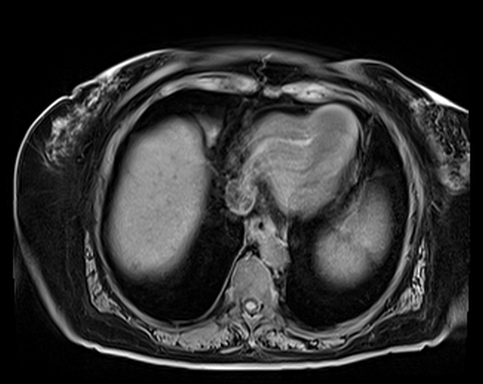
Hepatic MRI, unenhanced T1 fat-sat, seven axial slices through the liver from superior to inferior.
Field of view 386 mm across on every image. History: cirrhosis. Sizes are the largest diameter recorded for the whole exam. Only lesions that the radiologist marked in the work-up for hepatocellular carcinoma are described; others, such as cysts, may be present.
(1/7) An observation of 12 mm in segment 7 is darker than the liver on pre-contrast T1.
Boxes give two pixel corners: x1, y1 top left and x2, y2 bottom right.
The observation in segment 7 lies within x1=130 y1=260 x2=141 y2=272.
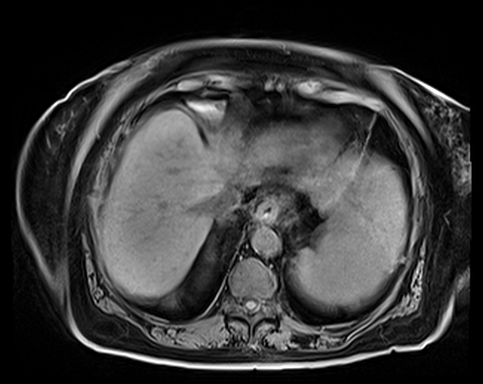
(2/7)
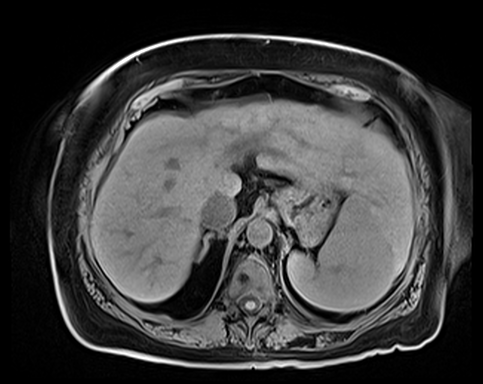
(3/7)
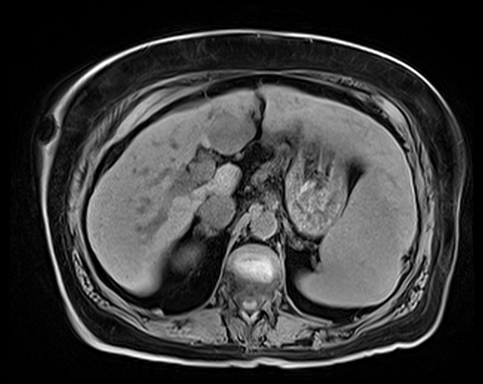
(4/7) An observation of 44 mm in segment 4 is darker than the liver on pre-contrast T1. Position of the observation in segment 4: x1=209 y1=114 x2=254 y2=155.
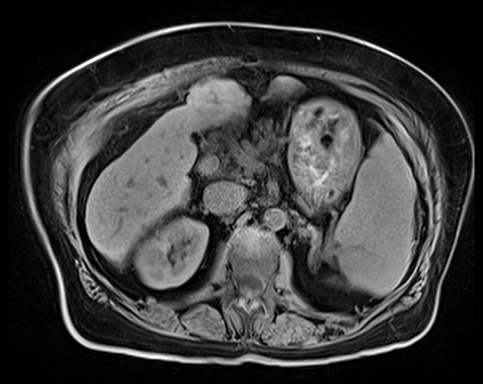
(5/7)
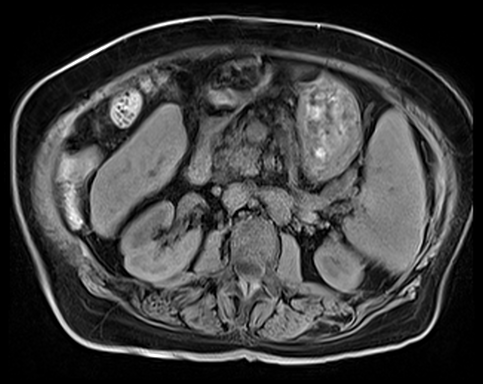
(6/7)
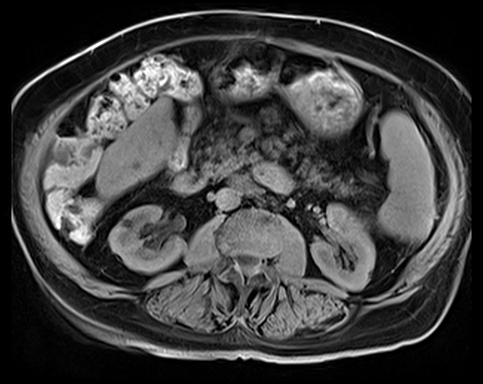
(7/7)
Two lesions marked on this exam: 44 mm segment 4 observation, LR-5, HCC by imaging; 12 mm segment 7 observation, LR-4, presumed dysplastic nodule. Single tumor, early stage by the Barcelona criteria. The radiologist recorded moderate cirrhotic distortion and varices as a sign of portal hypertension.